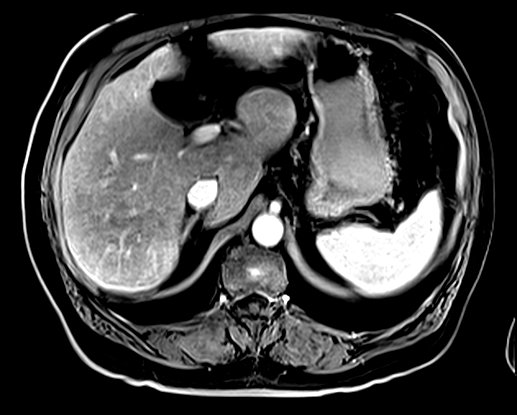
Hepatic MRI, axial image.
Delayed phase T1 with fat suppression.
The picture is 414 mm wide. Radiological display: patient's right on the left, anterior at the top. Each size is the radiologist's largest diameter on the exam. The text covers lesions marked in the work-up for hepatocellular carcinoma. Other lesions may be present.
FINDINGS: This image shows a 1.2 cm lesion in segment III. It has nearly the same signal as the liver in the delayed phase and shows no capsule. Washout in the delayed phase was recorded for this lesion and is subtle at most on this image.
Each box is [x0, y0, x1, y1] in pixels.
Bounding box of the lesion: [272, 40, 281, 55].
Impression: With all sequences, the radiologist's category is LI-RADS LR-5. Diagnosed as hepatocellular carcinoma on imaging.